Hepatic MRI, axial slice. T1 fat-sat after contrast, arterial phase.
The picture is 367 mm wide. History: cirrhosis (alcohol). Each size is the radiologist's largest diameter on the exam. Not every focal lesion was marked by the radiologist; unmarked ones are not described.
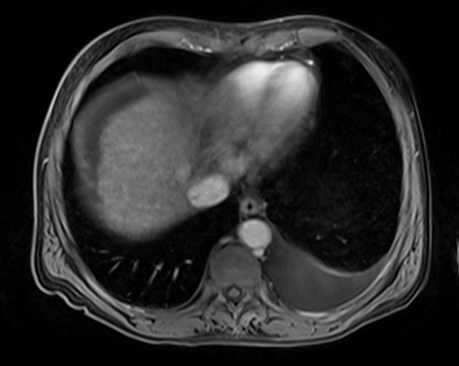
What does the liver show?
A 1.6 cm observation in segment VIII is seen. It is brighter than the liver in the arterial phase.
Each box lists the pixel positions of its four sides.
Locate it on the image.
Bounding box of the observation: left=176, top=163, right=190, bottom=181. A second reader placed it within left=176, top=164, right=188, bottom=183.
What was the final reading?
Reading of the full exam: LR-5 (definitely HCC). HCC by imaging criteria.